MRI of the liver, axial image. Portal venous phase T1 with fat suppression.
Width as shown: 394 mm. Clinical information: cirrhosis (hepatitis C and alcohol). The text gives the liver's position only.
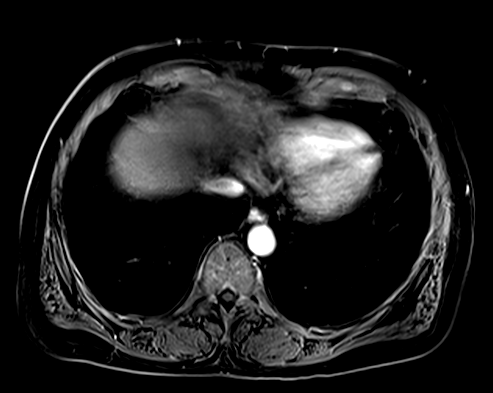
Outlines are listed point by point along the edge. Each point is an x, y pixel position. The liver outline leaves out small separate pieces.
The liver's border passes through 194,93 223,93 241,97 265,119 265,126 253,139 248,152 218,160 210,167 206,177 198,185 179,195 146,195 123,187 113,177 108,166 108,154 110,152 111,145 118,135 138,116 157,107 166,107.